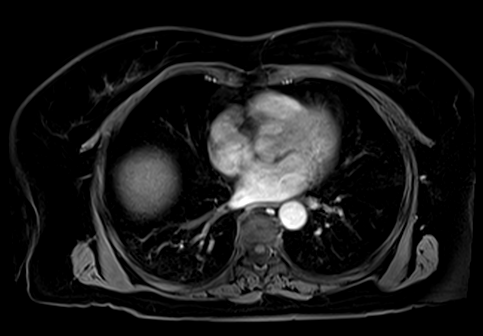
Hepatic MRI, transverse image.
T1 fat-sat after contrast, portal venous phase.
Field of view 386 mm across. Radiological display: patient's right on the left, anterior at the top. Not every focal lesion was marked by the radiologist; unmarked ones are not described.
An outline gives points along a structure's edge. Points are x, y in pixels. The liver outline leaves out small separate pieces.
The liver's border passes through (143, 152) (151, 152) (153, 154) (160, 154) (163, 157) (166, 157) (175, 164) (175, 169) (178, 172) (178, 187) (172, 202) (165, 209) (154, 214) (141, 214) (130, 209) (121, 200) (115, 186) (115, 175) (117, 173) (118, 166) (130, 157).